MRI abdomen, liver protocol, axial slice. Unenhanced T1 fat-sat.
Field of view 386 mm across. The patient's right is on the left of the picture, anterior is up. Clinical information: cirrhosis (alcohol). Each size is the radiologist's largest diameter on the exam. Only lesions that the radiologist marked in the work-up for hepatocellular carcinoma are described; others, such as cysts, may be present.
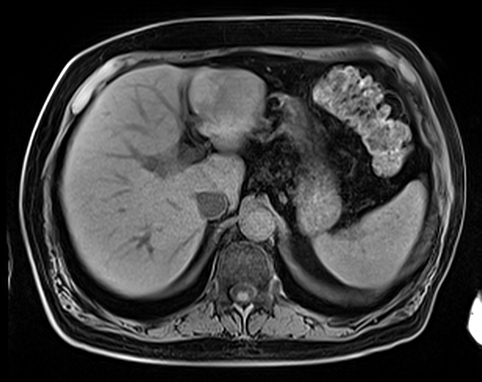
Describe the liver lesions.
Lesion of 6.2 cm in segments 2 and 3. It has nearly the same signal as the liver on pre-contrast T1.
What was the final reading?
On the whole exam it was read as LI-RADS category LR-5 (definitely HCC). HCC by imaging criteria.